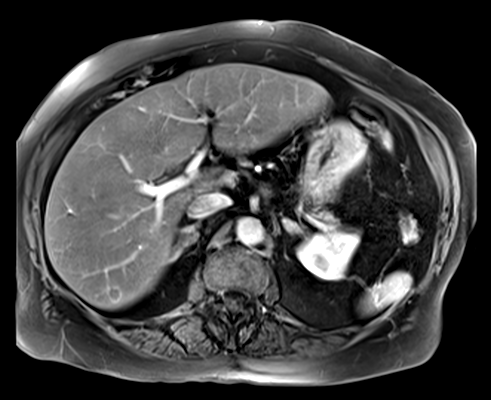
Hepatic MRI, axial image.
T1 fat-sat after contrast, portal venous phase.
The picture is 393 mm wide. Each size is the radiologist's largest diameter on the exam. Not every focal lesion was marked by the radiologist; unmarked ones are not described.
There is an observation of 16 mm in segment 7. It is about isointense to the liver in the portal venous phase and has an enhancing capsule. Washout in the portal venous phase was recorded for this lesion and is subtle at most on this image.
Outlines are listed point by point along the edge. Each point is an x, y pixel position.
The outline of the observation runs through 113,286 117,286 121,292 121,296 116,303 113,303 107,294 108,289.